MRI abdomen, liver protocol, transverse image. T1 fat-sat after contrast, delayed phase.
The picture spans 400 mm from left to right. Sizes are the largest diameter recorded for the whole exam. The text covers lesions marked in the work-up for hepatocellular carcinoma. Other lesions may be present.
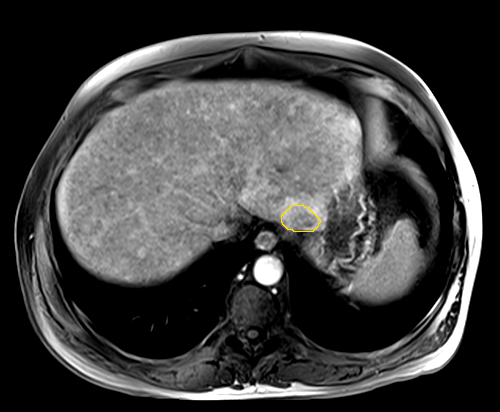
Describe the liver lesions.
A 28 mm observation in segment 2 is seen. It shows washout in the delayed phase and has an enhancing capsule.
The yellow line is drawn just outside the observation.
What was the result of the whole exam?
On the whole exam it was read as LR-5, definitely HCC. Diagnosed as hepatocellular carcinoma on imaging.